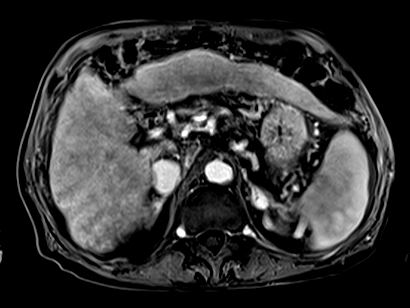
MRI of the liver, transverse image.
Fat-suppressed T1, portal venous phase.
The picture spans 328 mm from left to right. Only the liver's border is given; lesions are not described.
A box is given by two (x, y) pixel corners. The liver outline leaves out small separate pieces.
Bounding box of the liver: (51, 52)-(342, 251).